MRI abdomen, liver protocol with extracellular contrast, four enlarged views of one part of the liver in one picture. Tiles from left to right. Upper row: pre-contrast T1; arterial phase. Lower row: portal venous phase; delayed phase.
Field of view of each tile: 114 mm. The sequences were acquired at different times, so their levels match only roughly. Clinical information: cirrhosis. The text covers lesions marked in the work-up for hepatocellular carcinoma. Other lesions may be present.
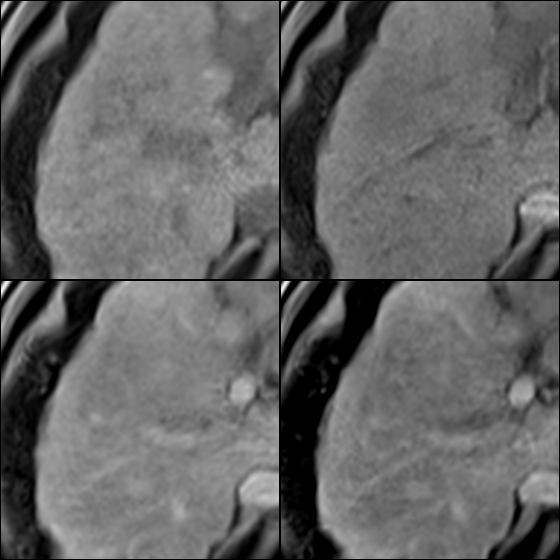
{"impression": "This patient had no HCC."}